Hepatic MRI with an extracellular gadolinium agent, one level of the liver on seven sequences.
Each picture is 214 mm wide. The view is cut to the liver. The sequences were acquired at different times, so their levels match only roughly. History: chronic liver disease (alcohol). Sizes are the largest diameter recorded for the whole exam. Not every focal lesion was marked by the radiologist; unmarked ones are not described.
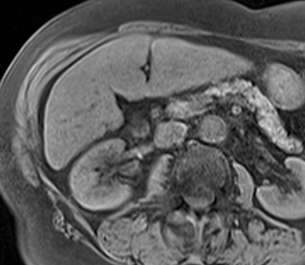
Image 1: Fat-suppressed T1 before contrast. A 14 mm segment 4 lesion is about isointense to the liver on pre-contrast T1.
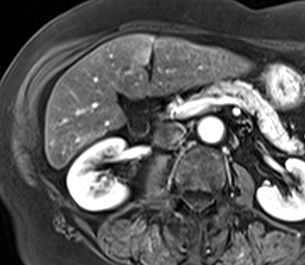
Image 2: T1 fat-sat after contrast, arterial phase. The lesion shows arterial phase hyperenhancement.
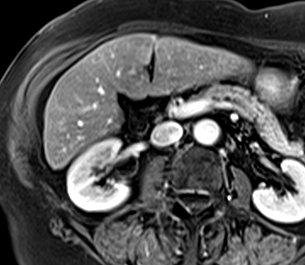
Image 3: Fat-suppressed T1, portal venous phase. The lesion is brighter than the liver in the portal venous phase.
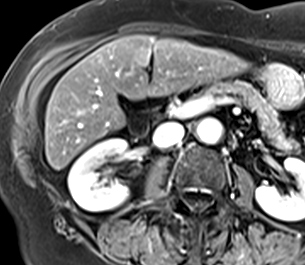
Image 4: Delayed phase T1 with fat suppression. The lesion is brighter than the liver in the delayed phase.
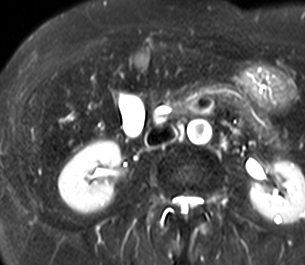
Image 5: T2 fat-sat. The lesion is hyperintense on T2.
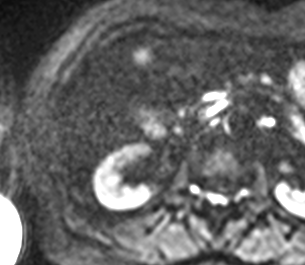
Image 6: Diffusion-weighted, high b-value (b = 800 s/mm²). The lesion is much brighter than the liver on high b-value diffusion.
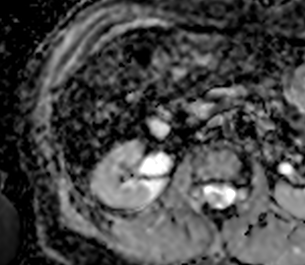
Image 7: ADC map. The lesion is visible on the ADC map.
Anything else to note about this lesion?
The radiologist also recorded an enhancing capsule. Washout was recorded for this lesion but is not obvious on these images.
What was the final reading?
Lesion of 14 mm in segment 4. LR-5, definitely HCC. Tissue diagnosis: well differentiated HCC.